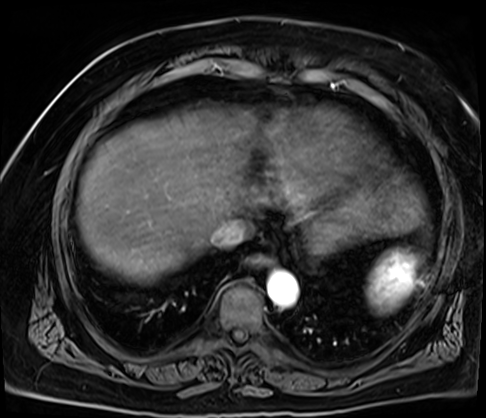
Hepatic MRI, axial image.
Fat-suppressed T1, arterial phase.
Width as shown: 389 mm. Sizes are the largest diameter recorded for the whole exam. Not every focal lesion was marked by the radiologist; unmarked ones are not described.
Conclusion: No hepatocellular carcinoma was diagnosed in this patient. No cirrhosis was recorded.
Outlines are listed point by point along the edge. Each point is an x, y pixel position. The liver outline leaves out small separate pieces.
The outline of the liver runs through 201,103 249,106 266,111 278,111 308,105 343,106 358,116 388,154 409,172 418,186 424,204 424,215 422,220 417,226 408,231 390,237 357,242 343,248 319,250 308,246 306,225 301,219 288,217 284,211 264,208 260,215 238,215 218,222 208,234 208,246 202,249 195,258 186,265 163,272 150,279 131,278 117,272 110,267 91,246 84,233 82,204 91,160 105,143 122,131 144,121 161,118 172,112.